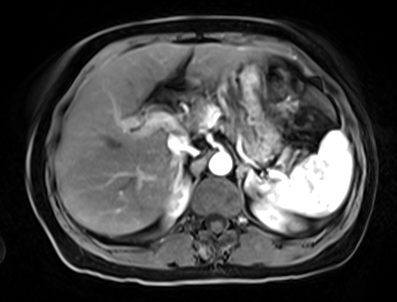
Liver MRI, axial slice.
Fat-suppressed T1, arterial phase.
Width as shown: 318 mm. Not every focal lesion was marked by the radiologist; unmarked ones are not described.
A segment 6 observation is seen. It has nearly the same signal as the liver in the arterial phase.
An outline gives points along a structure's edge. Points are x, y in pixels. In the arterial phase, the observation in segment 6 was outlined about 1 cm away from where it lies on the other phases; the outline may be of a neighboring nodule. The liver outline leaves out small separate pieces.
The liver's border passes through 155,44 213,45 238,50 274,52 255,62 239,60 215,76 204,80 194,80 188,76 188,68 194,58 194,51 191,48 178,59 163,77 155,81 137,108 125,113 119,121 123,131 129,138 148,137 154,135 160,130 163,130 166,134 165,144 169,152 168,164 170,167 170,180 162,206 157,215 150,222 141,227 125,231 103,231 95,229 79,221 68,208 66,204 66,195 60,183 60,155 66,143 66,128 68,120 73,107 86,88 106,67 127,54.